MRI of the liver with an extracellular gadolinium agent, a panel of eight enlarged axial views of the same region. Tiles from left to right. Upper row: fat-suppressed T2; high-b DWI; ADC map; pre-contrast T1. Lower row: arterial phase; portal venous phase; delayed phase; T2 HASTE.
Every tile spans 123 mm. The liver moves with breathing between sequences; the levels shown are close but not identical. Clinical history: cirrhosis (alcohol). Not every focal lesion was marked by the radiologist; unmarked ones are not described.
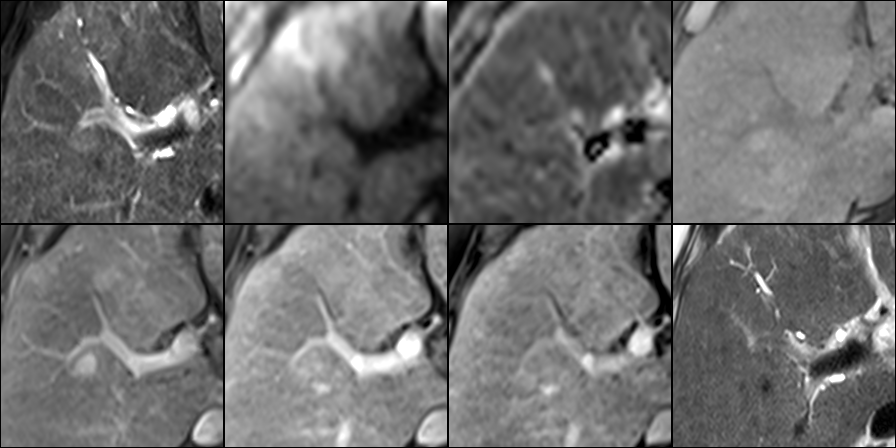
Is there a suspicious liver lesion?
There is a 14 mm segment V nodule. It is mildly hyperintense on T2. It is brighter than the liver on pre-contrast T1. It enhances more than the liver in the arterial phase. It is about isointense to the liver in the portal venous phase. It has nearly the same signal as the liver in the delayed phase and is bordered by an enhancing capsule. It has no correlate on high b-value diffusion or on the ADC map. The radiologist also recorded washout, which is at most subtle on these views. No restricted diffusion is seen.
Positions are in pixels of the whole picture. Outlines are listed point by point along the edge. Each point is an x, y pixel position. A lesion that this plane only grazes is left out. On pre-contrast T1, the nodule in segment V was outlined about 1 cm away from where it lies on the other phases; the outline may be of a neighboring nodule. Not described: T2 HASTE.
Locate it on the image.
Outline of the nodule in segment V on the delayed phase tile: 533,356 539,358 542,362 542,368 537,372 530,372 525,368 528,359.
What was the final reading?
14 mm segment V nodule. LR-5 (definitely HCC). HCC by imaging criteria. Also in view: a 15 mm segment IV nodule (LR-4, presumed dysplastic nodule).